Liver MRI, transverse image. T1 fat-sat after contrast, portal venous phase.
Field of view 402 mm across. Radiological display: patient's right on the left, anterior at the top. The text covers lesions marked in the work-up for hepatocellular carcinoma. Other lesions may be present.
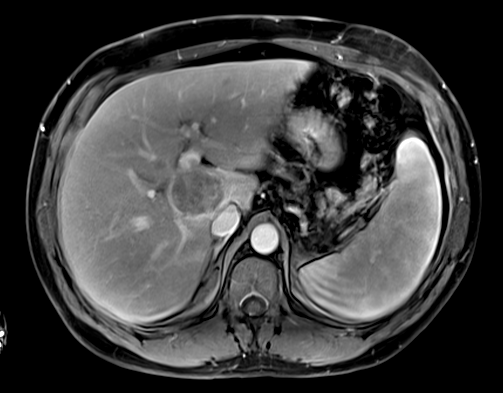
A 70 mm lesion in segment 1 is seen. It is darker than the liver in the portal venous phase (washout) and is bordered by an enhancing capsule.
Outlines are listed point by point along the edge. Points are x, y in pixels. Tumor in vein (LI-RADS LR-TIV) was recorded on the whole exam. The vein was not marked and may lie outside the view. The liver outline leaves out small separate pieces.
Recorded diagnosis: HCC.
Liver outline: 253,62 301,62 306,65 281,92 276,112 262,130 258,147 258,163 255,167 252,169 240,169 226,164 219,164 210,160 204,153 202,153 198,158 198,164 201,166 221,168 228,172 241,175 252,175 254,177 254,185 248,208 244,210 237,201 231,201 211,217 209,221 209,245 205,259 195,274 186,299 175,310 153,320 139,320 120,315 107,308 90,291 77,271 66,248 64,236 64,199 66,186 70,178 71,168 77,148 85,132 91,125 93,118 109,100 143,78 174,71 208,68 210,66 239,65.